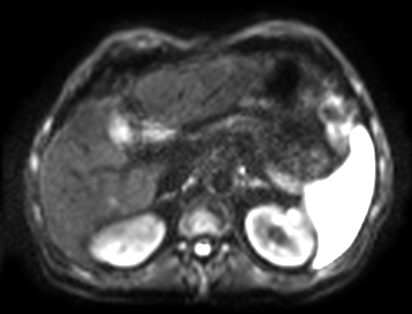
Liver MRI, transverse image.
DWI at high b-value (b = 800).
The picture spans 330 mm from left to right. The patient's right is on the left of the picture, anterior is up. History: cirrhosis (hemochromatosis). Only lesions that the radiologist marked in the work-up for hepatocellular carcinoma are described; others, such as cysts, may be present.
FINDINGS: A 10 mm nodule in segment VI is seen. It is hyperintense on high b-value diffusion.
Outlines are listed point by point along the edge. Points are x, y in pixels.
Outline of the nodule: (111, 196) (115, 200) (115, 204) (108, 205) (107, 200).
IMPRESSION: On the whole exam it was read as LR-4, probably HCC. Recorded as a presumed dysplastic nodule; not diagnosed as HCC.